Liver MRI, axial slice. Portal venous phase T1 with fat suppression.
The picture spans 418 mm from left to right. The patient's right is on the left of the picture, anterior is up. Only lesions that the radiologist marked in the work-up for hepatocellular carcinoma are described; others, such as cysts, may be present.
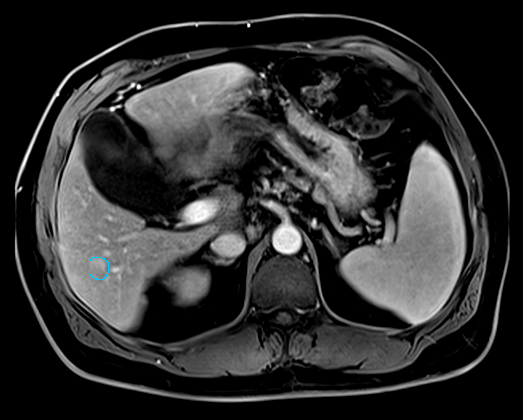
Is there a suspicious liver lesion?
There is a lesion of 21 mm in segment VI. It shows no washout in the portal venous phase and has no enhancing capsule.
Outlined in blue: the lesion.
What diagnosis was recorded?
On the whole exam it was read as LR-3 (intermediate probability of malignancy). The radiologist's working diagnosis was a dysplastic nodule.